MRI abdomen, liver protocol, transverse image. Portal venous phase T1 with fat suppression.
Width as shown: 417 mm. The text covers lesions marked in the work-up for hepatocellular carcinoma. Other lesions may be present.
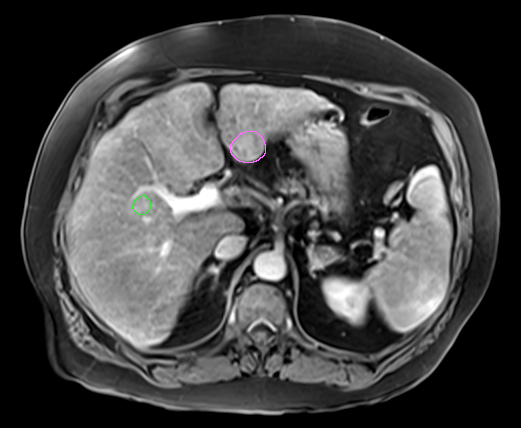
Findings: This image shows a 14 mm observation in segment 5. It is about isointense to the liver in the portal venous phase. An enhancing capsule in the portal venous phase was recorded for this lesion. Washout in the portal venous phase was recorded for this lesion and is subtle at most on this image. 25 mm segment 3 observation. It is brighter than the liver in the portal venous phase. An enhancing capsule in the portal venous phase was recorded for this lesion. Washout in the portal venous phase was recorded for this lesion but is not obvious on this image.
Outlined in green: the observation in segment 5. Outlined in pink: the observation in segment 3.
Summary: Whole exam. The observation in segment 5: LR-5, HCC by imaging. The observation in segment 3: LR-5, HCC by imaging.